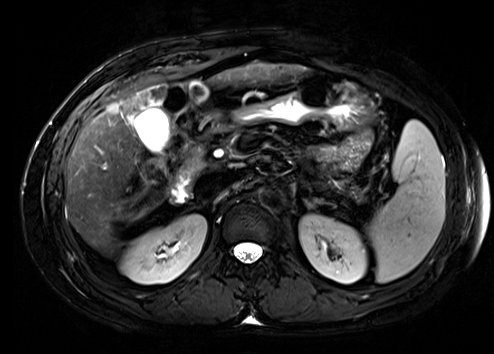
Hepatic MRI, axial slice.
T2 with fat suppression.
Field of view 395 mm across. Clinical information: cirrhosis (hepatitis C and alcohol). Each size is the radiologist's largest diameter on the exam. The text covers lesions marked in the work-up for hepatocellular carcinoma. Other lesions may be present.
{"findings": "There is a nodule of 1.2 cm in segment 5. It is brighter than the liver on T2.", "impression": "With all sequences, the radiologist's category is LI-RADS category LR-5 (definitely HCC). HCC by imaging criteria."}